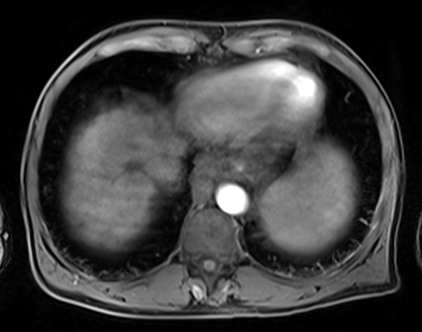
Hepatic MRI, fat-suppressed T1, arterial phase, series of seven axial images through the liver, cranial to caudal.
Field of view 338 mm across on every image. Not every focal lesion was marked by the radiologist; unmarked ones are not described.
(1/7)
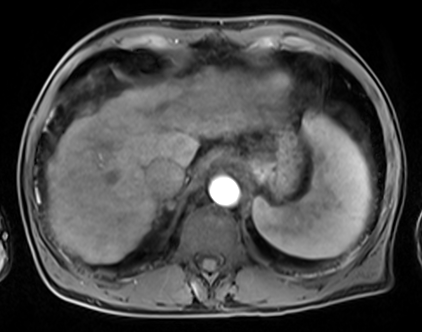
(2/7)
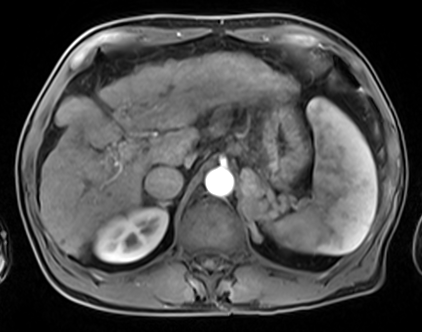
(3/7)
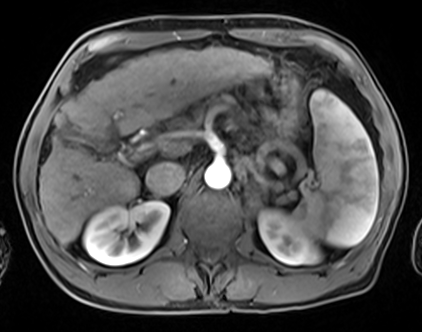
(4/7)
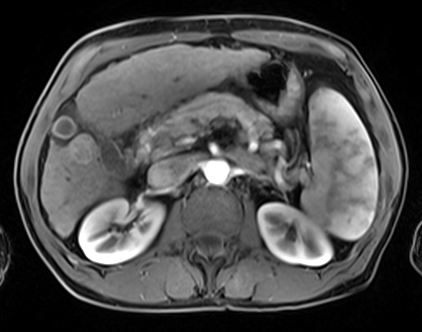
(5/7) A 2.9 cm observation in segment V is hyperintense in the arterial phase.
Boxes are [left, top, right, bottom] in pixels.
Position of the observation: [68, 134, 95, 165].
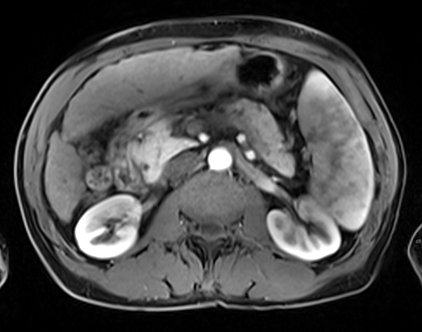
(6/7)
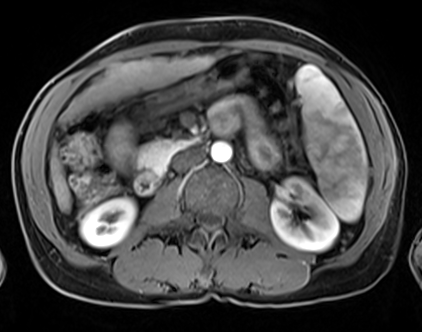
(7/7)
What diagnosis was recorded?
Marked on the whole exam (one): observation of 2.9 cm in segment V, LR-5, biopsy-proven HCC. Single tumor, early stage by the Barcelona criteria. Background: cirrhosis. Background liver as recorded for the exam: extensive cirrhotic distortion, a nodular contour and varices as a sign of portal hypertension.